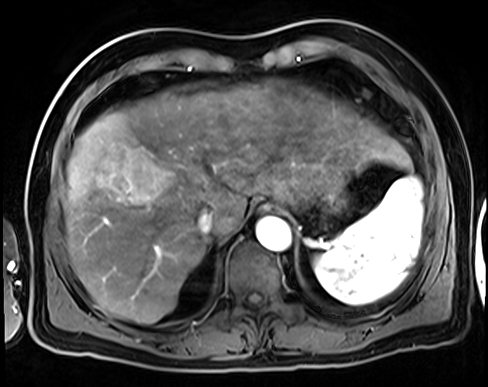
MRI abdomen, liver protocol, axial slice.
Arterial phase T1 with fat suppression.
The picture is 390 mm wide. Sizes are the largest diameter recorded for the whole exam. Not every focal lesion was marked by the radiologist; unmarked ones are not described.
{"findings": "This image shows a 70 mm segment VIII lesion. It shows arterial phase hyperenhancement.",
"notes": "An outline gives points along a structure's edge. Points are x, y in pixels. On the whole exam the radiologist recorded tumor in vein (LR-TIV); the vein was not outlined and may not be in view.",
"position": "The outline of the lesion runs through 119,139 127,140 139,148 154,165 165,172 172,172 175,182 150,200 140,203 119,202 100,192 93,179 97,156 111,142.", "impression": "Recorded as hepatocellular carcinoma."}